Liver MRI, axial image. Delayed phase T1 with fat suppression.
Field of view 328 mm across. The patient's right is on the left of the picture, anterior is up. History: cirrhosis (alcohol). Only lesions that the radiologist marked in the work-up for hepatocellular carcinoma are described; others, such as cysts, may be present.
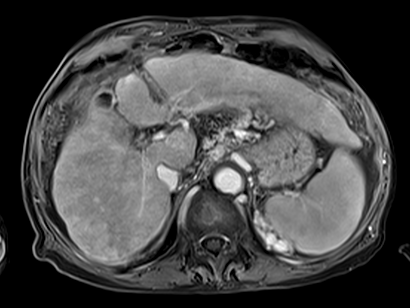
Findings: A 13 mm segment VII observation is seen. It is partly darker than the liver in the delayed phase (subtle washout).
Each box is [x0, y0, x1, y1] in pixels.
The observation lies within [87, 218, 99, 229].
Impression: With all sequences, the radiologist's category is LI-RADS category LR-5 (definitely HCC). Biopsy showed moderately differentiated hepatocellular carcinoma.